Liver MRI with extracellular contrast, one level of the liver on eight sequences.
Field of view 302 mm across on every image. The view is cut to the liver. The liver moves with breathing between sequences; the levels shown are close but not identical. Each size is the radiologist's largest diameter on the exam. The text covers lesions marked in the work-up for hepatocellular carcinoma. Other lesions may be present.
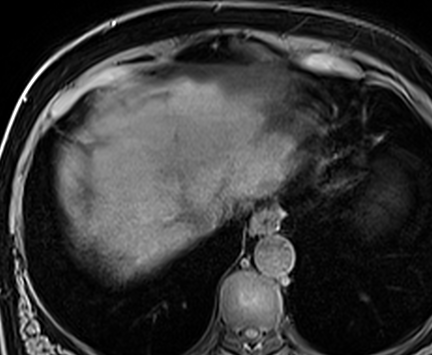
Image 1 of 8: Fat-suppressed T1 before contrast.
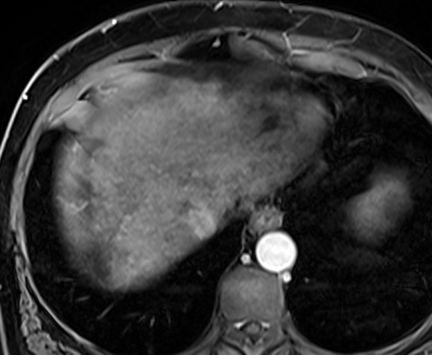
Image 2 of 8: Fat-suppressed T1, arterial phase.
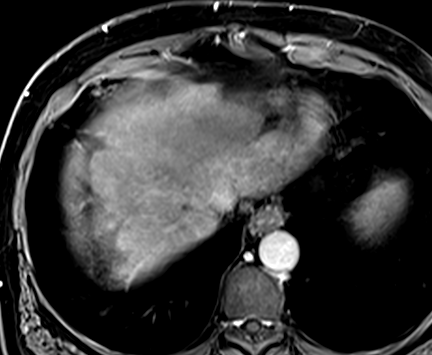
Image 3 of 8: Fat-suppressed T1, portal venous phase.
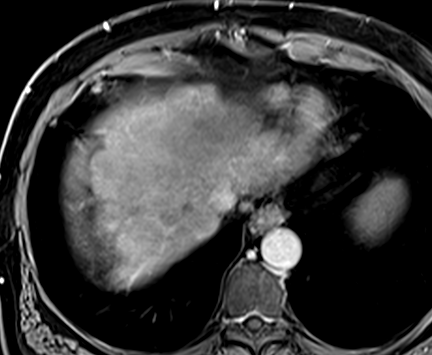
Image 4 of 8: Fat-suppressed T1, delayed phase.
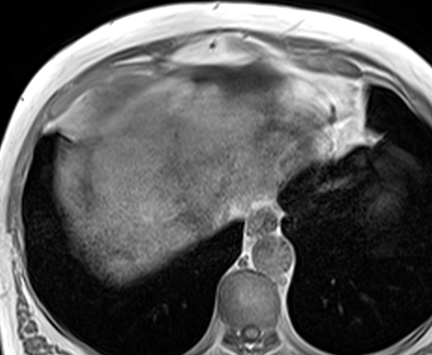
Image 5 of 8: T1 in-phase.
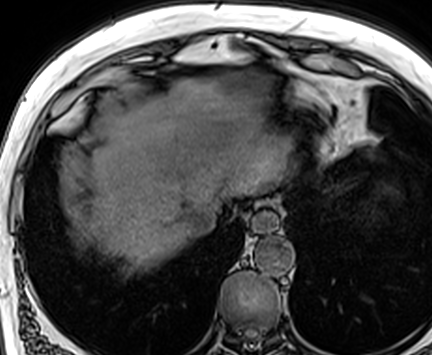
Image 6 of 8: Opposed-phase T1.
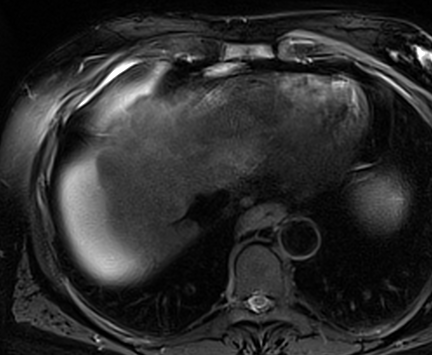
Image 7 of 8: T2 with fat suppression.
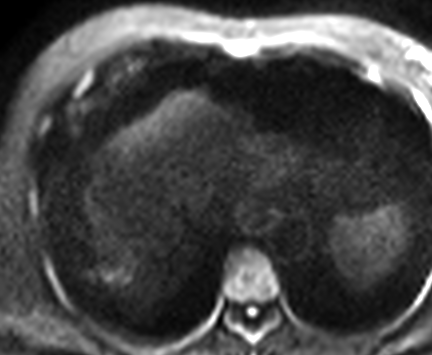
Image 8 of 8: DWI at high b-value (b = 800 s/mm²).
Conclusion: No HCC was found on this exam. Background: cirrhosis.